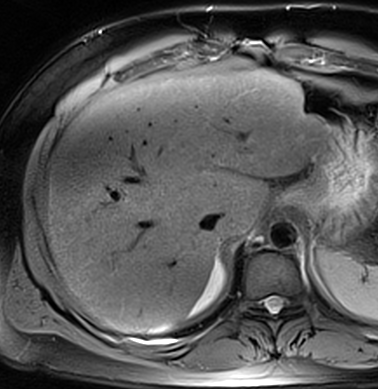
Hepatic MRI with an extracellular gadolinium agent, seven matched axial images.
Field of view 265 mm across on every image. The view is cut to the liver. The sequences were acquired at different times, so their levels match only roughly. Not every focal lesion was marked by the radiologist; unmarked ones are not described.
Image 1: Fat-suppressed T2.
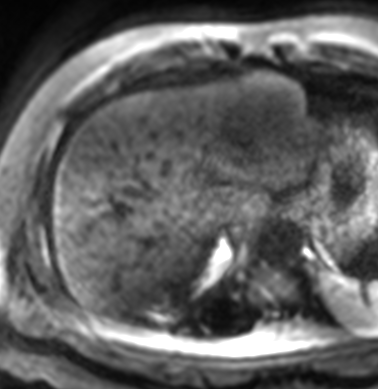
Image 2: DWI at high b-value, b800.
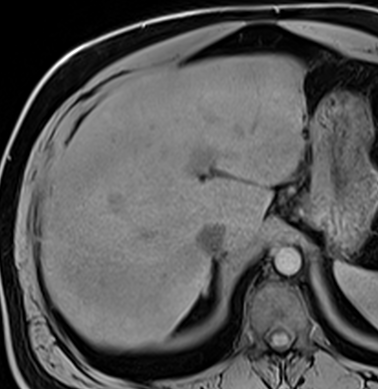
Image 3: Fat-suppressed T1 before contrast.
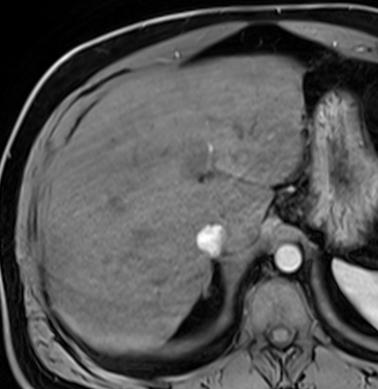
Image 4: First of three arterial acquisitions.
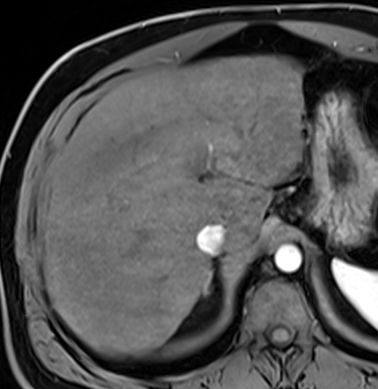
Image 5: Arterial phase, second of three in one breath-hold.
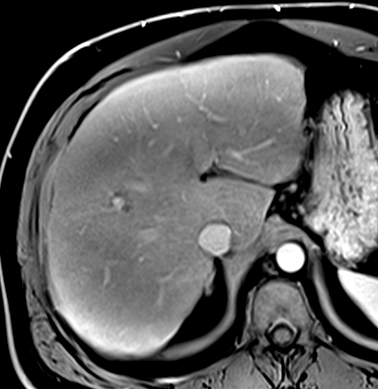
Image 6: Fat-suppressed T1, portal venous phase.
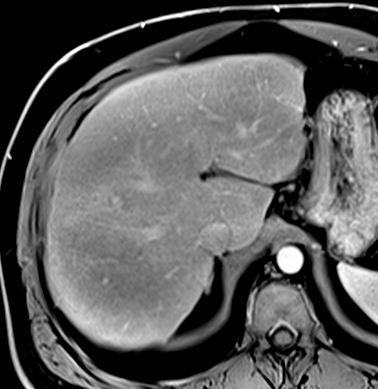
Image 7: Fat-suppressed T1, delayed phase.
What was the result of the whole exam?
No HCC was found on this exam. The liver is cirrhotic.